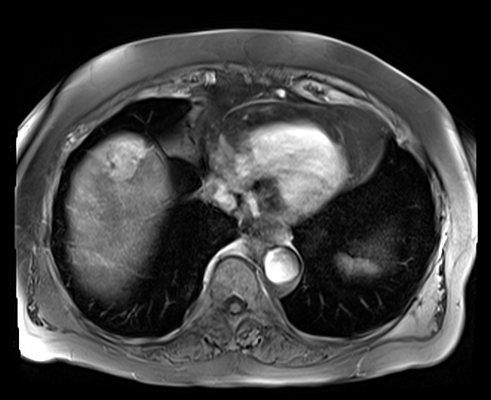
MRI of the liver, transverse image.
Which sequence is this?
Arterial phase T1 with fat suppression.
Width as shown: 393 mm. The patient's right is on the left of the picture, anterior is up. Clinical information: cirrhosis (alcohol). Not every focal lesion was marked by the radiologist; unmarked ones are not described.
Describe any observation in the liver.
Observation of 57 mm in segment VIII. It shows arterial phase hyperenhancement.
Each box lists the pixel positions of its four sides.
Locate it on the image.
Position of the observation: left=89, top=135, right=144, bottom=181.
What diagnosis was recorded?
On the whole exam it was read as LI-RADS LR-5. HCC by imaging criteria.